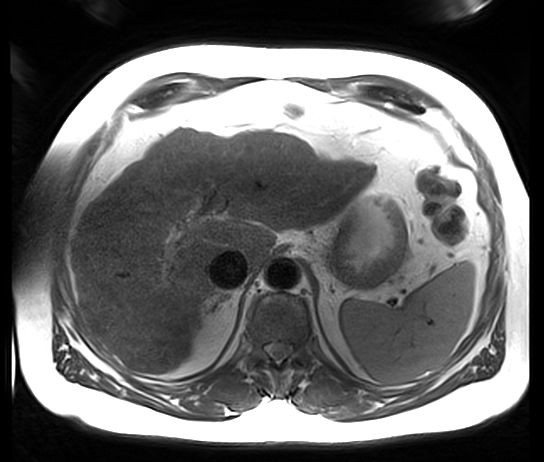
Hepatic MRI, transverse image.
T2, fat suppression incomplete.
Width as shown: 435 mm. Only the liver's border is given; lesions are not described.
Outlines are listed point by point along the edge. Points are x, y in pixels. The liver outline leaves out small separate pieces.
Liver outline: 175,130 202,131 204,133 216,133 218,135 232,136 240,135 242,133 279,133 303,143 334,162 345,163 347,165 358,165 362,167 367,174 367,184 360,189 349,193 333,204 323,214 310,221 303,221 290,226 278,226 271,234 271,243 265,255 253,266 249,265 247,256 239,248 225,248 217,251 206,262 204,266 204,274 213,282 229,284 228,291 216,301 201,325 196,328 189,352 182,360 163,369 142,369 109,350 89,325 81,302 81,293 74,278 74,249 72,245 74,243 76,229 91,207 148,152 153,143.